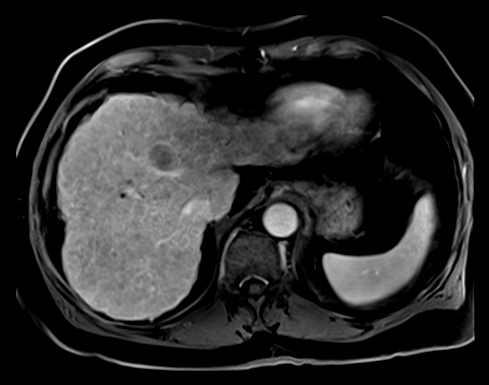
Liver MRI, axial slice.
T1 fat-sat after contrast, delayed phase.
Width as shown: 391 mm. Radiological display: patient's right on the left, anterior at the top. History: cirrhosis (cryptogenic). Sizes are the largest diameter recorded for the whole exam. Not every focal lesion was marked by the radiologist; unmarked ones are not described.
FINDINGS: A 31 mm lesion in segment 4 is seen. It shows washout in the delayed phase and has an enhancing capsule.
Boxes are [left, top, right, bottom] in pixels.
Bounding box of the lesion: [148, 144, 180, 172].